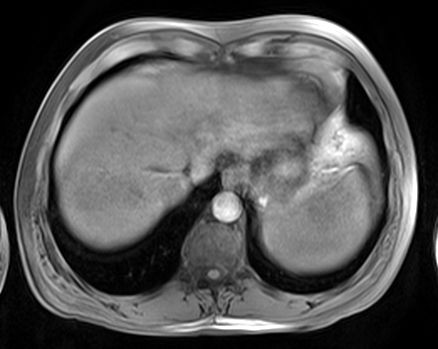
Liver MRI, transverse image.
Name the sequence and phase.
Fat-suppressed T1 before contrast.
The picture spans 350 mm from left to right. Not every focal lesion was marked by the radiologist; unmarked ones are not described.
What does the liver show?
There is a 32 mm segment VII lesion. It is darker than the liver on pre-contrast T1. It is cut away from its widest part here.
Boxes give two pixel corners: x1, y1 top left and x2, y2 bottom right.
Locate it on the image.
Bounding box of the lesion: x1=161 y1=180 x2=187 y2=204.
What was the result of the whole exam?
On the whole exam it was read as LI-RADS category LR-5 (definitely HCC). Tissue diagnosis: moderately differentiated HCC.